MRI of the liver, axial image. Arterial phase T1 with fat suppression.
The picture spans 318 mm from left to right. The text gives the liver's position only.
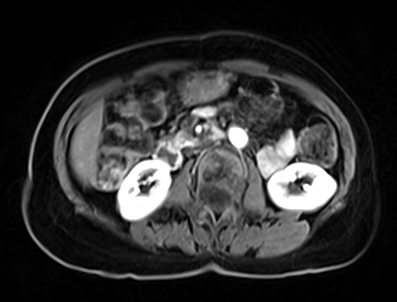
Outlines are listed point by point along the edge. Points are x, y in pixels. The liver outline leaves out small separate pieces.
The outline of the liver runs through (100, 105) (98, 133) (93, 152) (95, 181) (89, 179) (85, 184) (82, 182) (73, 166) (71, 155) (73, 134) (79, 122).